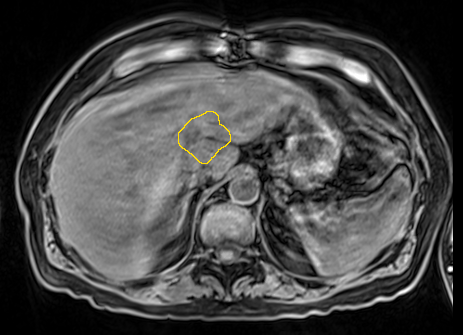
MRI of the liver, axial image.
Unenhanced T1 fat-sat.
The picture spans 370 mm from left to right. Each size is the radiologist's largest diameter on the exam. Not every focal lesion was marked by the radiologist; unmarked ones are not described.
FINDINGS: Observation in segments 2 and 4. It is about isointense to the liver on pre-contrast T1.
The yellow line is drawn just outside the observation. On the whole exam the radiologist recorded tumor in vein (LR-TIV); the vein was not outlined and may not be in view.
Conclusion: Tissue diagnosis: well differentiated HCC.